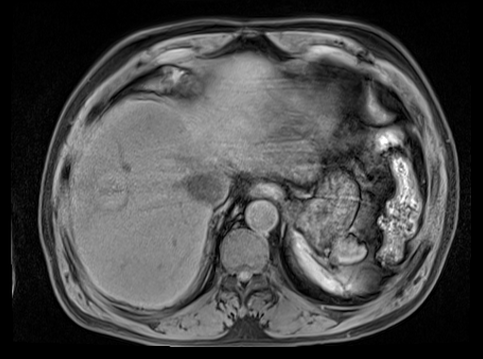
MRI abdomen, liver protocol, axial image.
Pre-contrast T1 with fat suppression.
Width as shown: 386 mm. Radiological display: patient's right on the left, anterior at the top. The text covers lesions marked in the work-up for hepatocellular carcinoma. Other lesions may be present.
Reading: This image shows an observation of 3.7 cm in segment VIII. It is about isointense to the liver on pre-contrast T1.
IMPRESSION: With all sequences, the radiologist's category is LI-RADS LR-5. Tissue diagnosis: moderately differentiated HCC.